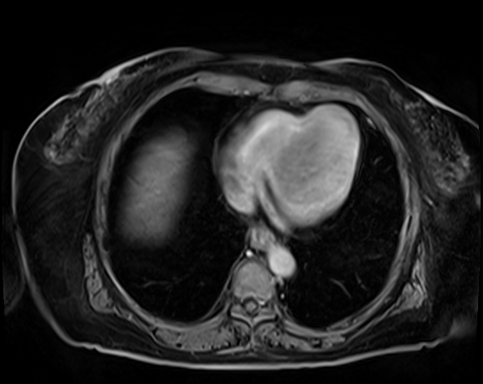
Hepatic MRI, axial slice.
Arterial phase T1 with fat suppression.
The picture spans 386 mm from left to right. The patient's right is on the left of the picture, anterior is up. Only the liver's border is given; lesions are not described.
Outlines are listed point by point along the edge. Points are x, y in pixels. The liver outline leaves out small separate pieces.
Liver outline: 175,134 182,136 188,145 181,195 175,218 169,230 159,238 136,237 131,234 128,228 127,213 132,196 135,170 140,156 143,151 154,142 166,139.